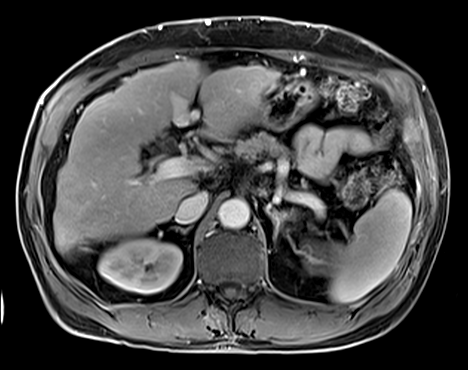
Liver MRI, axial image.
T1 fat-sat after contrast, portal venous phase.
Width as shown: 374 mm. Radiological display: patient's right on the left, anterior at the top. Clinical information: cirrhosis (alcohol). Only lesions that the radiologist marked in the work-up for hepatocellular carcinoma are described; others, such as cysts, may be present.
This image shows a 16 mm nodule in segment 3. It shows no washout in the portal venous phase and has no enhancing capsule.
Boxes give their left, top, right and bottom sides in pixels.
Position of the nodule: left=203, top=102, right=220, bottom=114. Reading of the full exam: LR-4, probably HCC. Biopsy showed moderately differentiated hepatocellular carcinoma.